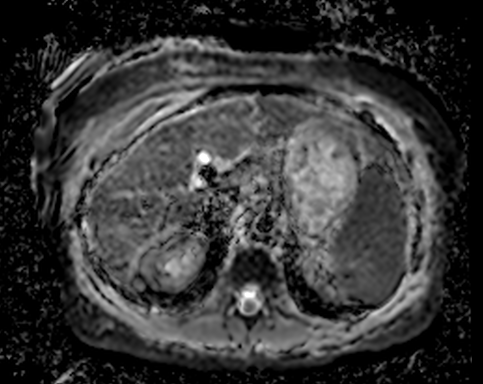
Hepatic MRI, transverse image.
Apparent diffusion coefficient map.
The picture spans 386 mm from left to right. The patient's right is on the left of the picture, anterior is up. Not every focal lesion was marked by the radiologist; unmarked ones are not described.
Findings: Lesion of 4.4 cm in segment 4. It is visible on the ADC map.
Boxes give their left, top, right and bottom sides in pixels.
Bounding box of the lesion: left=210, top=124, right=250, bottom=157.
Summary: Reading of the full exam: LI-RADS LR-5. Diagnosed as hepatocellular carcinoma on imaging.